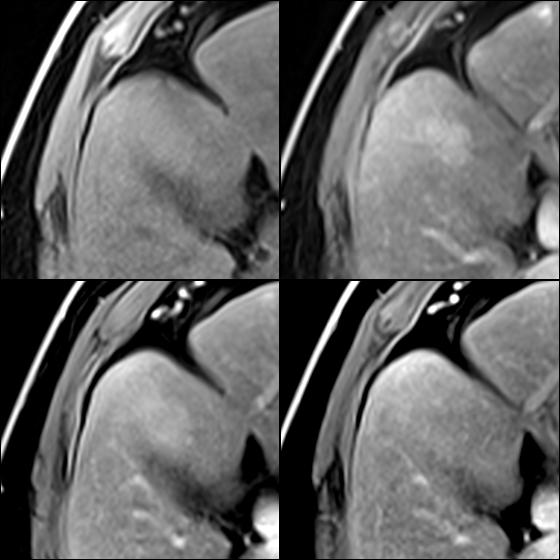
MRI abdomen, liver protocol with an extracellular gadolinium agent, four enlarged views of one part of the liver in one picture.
Tiles from left to right. Upper row: pre-contrast T1; arterial phase. Lower row: portal venous phase; delayed phase.
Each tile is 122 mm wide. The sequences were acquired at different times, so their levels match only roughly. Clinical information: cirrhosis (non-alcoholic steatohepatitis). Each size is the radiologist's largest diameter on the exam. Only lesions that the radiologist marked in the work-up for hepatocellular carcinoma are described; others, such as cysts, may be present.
Description: A 3.2 cm lesion in segment IV is seen. It can be seen on pre-contrast T1. It enhances more than the liver in the arterial phase. It stays brighter than the liver in the portal venous phase (no washout). It shows subtle washout in the delayed phase. An enhancing capsule in the delayed phase was recorded for this lesion.
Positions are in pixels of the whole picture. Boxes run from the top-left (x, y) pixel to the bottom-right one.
Position of the lesion on the delayed phase tile: (427, 405) to (467, 442).
Conclusion: 3.2 cm lesion in segment IV. Major features: arterial phase hyperenhancement, washout and an enhancing capsule. LI-RADS LR-5. Diagnosed as hepatocellular carcinoma on imaging.